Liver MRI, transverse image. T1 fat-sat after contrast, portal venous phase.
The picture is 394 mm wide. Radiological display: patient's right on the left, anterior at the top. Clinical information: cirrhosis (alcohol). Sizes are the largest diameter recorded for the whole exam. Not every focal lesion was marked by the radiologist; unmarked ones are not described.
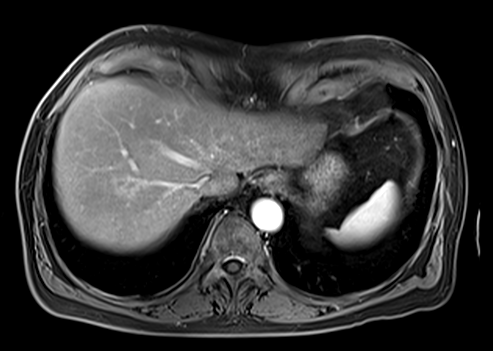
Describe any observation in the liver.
An observation of 30 mm in segment VII is seen. It is about isointense to the liver in the portal venous phase. An enhancing capsule in the portal venous phase was recorded for this lesion. Washout in the portal venous phase was recorded for this lesion and is subtle at most on this image.
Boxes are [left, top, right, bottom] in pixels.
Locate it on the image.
Bounding box of the observation: [116, 180, 148, 203].
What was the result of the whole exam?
Reading of the full exam: LR-5 (definitely HCC). Tissue diagnosis: poorly differentiated HCC.